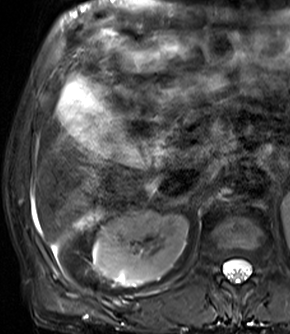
MRI abdomen, liver protocol with gadolinium, one level of the liver on seven sequences.
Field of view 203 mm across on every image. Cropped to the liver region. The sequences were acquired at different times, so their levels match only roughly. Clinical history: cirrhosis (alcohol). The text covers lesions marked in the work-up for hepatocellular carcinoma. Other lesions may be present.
(1/7) Fat-suppressed T2.
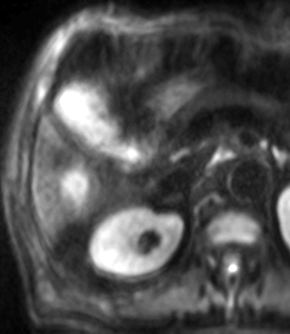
(2/7) DWI at high b-value (b = 600 s/mm²). A 3.0 cm lesion in segment V is brighter than the liver on high b-value diffusion.
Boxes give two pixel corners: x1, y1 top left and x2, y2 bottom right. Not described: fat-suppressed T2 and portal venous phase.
Position of the lesion: x1=62 y1=171 x2=87 y2=211.
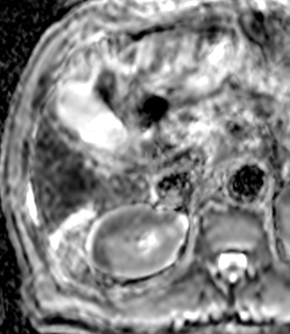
(3/7) Apparent diffusion coefficient map. The lesion has a lower ADC than the liver. Position of the lesion: x1=60 y1=169 x2=86 y2=204.
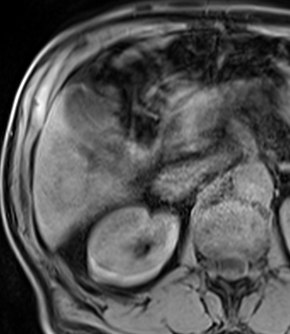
(4/7) Fat-suppressed T1 before contrast. The lesion has nearly the same signal as the liver on pre-contrast T1. Bounding box of the lesion: x1=62 y1=177 x2=82 y2=202.
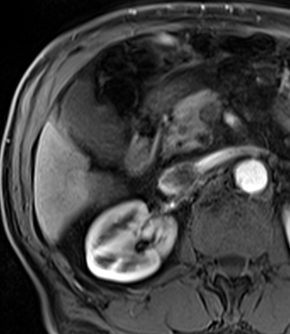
(5/7) Fat-suppressed T1, arterial phase. The lesion has nearly the same signal as the liver in the arterial phase. Bounding box of the lesion: x1=65 y1=169 x2=88 y2=207.
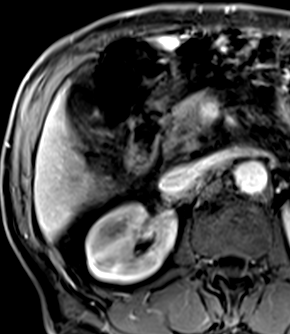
(6/7) Fat-suppressed T1, portal venous phase.
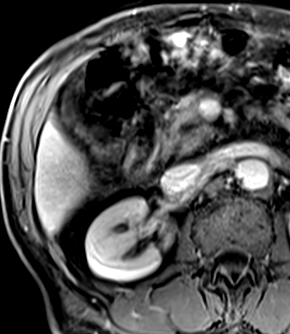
(7/7) T1 fat-sat after contrast, delayed phase. The lesion washes out in the delayed phase and has no enhancing capsule. Bounding box of the lesion: x1=68 y1=166 x2=88 y2=192.
{"findings": "The radiologist also recorded arterial phase hyperenhancement, which is hard to see on these images. It restricts diffusion: bright at high b-value and dark on the ADC map.", "impression": "3.0 cm lesion in segment V. Major LI-RADS features recorded: arterial phase hyperenhancement and washout. LI-RADS LR-5. Diagnosed as hepatocellular carcinoma on imaging."}